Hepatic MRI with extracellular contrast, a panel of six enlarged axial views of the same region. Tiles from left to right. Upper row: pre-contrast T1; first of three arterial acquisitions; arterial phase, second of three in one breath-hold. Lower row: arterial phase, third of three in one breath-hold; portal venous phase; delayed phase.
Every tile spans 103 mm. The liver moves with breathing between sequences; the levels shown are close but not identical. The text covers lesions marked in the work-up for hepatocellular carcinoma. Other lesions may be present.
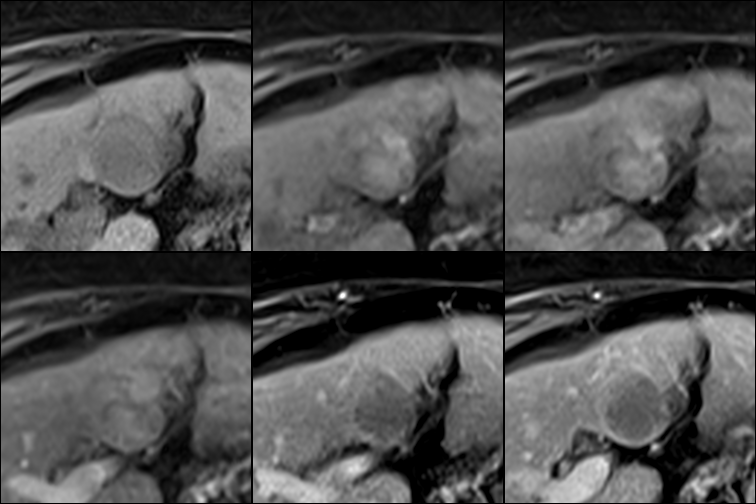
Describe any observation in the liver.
There is a 44 mm segment 4 mass. It has low signal on pre-contrast T1. It shows arterial phase hyperenhancement. It washes out in the portal venous phase. It shows washout in the delayed phase. An enhancing capsule was recorded for this lesion.
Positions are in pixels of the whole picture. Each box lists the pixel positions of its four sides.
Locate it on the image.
Position of the mass on the portal venous phase tile: left=352, top=368, right=412, bottom=445.
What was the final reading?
44 mm segment 4 mass. Major features: arterial phase hyperenhancement, washout and an enhancing capsule. Further features on the exam: fat in the lesion. LI-RADS category LR-5 (definitely HCC). Diagnosed as hepatocellular carcinoma on imaging.